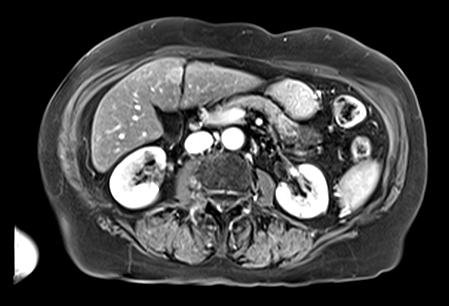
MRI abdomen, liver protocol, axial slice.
Delayed phase T1 with fat suppression.
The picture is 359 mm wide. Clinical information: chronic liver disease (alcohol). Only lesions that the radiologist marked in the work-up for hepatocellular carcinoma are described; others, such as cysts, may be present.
Findings: There is a 14 mm segment IV lesion. It is brighter than the liver in the delayed phase and has an enhancing capsule. Washout in the delayed phase was recorded for this lesion but is not obvious on this image.
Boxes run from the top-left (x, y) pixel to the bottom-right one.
Bounding box of the lesion: (169, 68) to (181, 83).
Conclusion: On the whole exam it was read as LR-5 (definitely HCC). Biopsy showed well differentiated hepatocellular carcinoma.